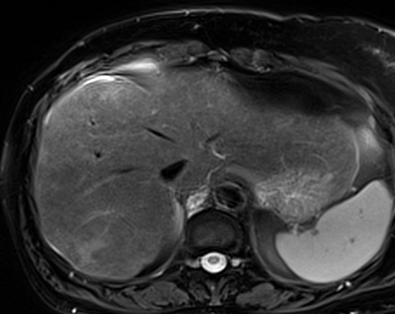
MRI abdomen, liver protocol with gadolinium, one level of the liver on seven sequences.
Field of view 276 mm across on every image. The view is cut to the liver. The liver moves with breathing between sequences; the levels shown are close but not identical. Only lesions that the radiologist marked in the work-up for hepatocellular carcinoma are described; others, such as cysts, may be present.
Image 1: Fat-suppressed T2. A 30 mm observation in segment VII is mildly hyperintense on T2.
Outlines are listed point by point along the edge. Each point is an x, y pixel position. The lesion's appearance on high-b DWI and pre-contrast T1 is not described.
The outline of the observation runs through (83, 229) (95, 229) (99, 240) (99, 247) (102, 250) (102, 256) (98, 261) (88, 255) (86, 248) (81, 242) (81, 232).
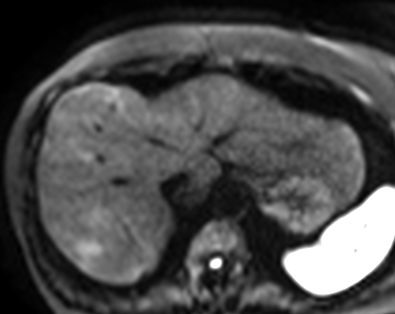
Image 2: Diffusion-weighted, high b-value.
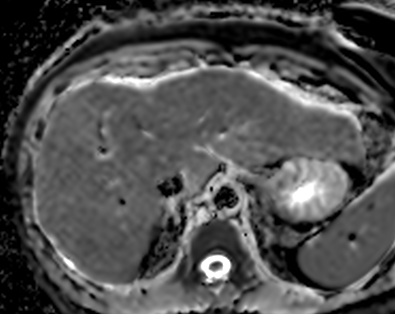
Image 3: Apparent diffusion coefficient map. The observation can be seen on the ADC map. Outline of the observation: (81, 236) (92, 238) (98, 244) (99, 248) (94, 254) (85, 256) (78, 245) (78, 239).
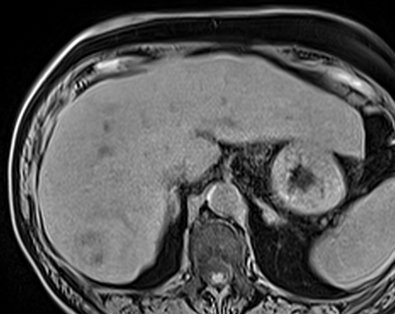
Image 4: Pre-contrast T1 with fat suppression.
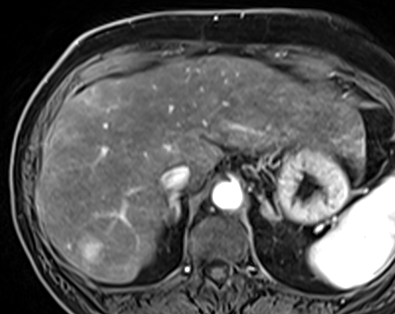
Image 5: Fat-suppressed T1, arterial phase. The observation shows arterial phase hyperenhancement. The outline of the observation runs through (85, 232) (96, 237) (104, 249) (104, 256) (97, 265) (92, 264) (82, 254) (80, 238).
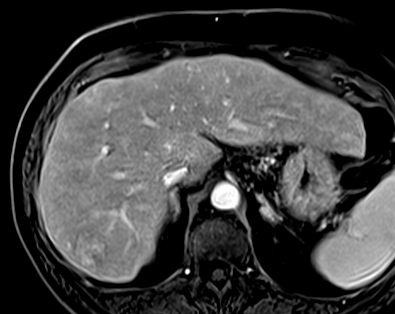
Image 6: T1 fat-sat after contrast, portal venous phase. The observation is about isointense to the liver in the portal venous phase. Outline of the observation: (87, 236) (96, 236) (101, 242) (103, 248) (101, 262) (95, 262) (87, 254) (84, 248) (84, 239).
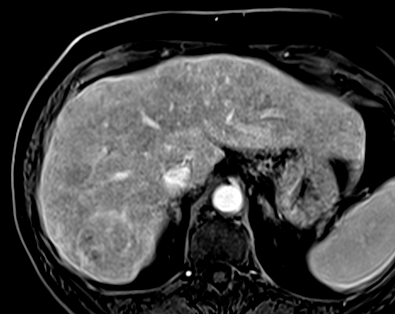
Image 7: T1 fat-sat after contrast, delayed phase. The observation is darker than the liver in the delayed phase (washout). Outline of the observation: (82, 232) (91, 232) (97, 235) (100, 239) (100, 243) (103, 247) (102, 266) (96, 265) (86, 258) (82, 252) (80, 248) (80, 237).
- Findings: An enhancing capsule was recorded for this lesion.
- Impression: 30 mm observation in segment VII. Major LI-RADS features recorded: arterial phase hyperenhancement, washout and an enhancing capsule. Also recorded: fat in the lesion. LR-5 (definitely HCC). Diagnosed as hepatocellular carcinoma on imaging.